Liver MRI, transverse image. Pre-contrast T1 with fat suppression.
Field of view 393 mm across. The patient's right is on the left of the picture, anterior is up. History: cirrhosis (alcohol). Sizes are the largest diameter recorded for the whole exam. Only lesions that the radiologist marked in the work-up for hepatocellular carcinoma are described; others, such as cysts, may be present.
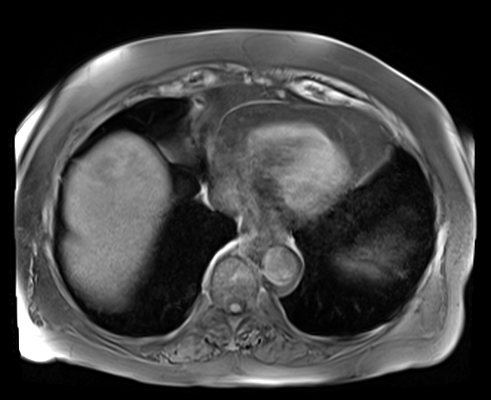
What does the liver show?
57 mm segment VIII observation. It has nearly the same signal as the liver on pre-contrast T1. This slice passes off its center.
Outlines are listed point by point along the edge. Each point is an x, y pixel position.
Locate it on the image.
The outline of the observation runs through 116,139 135,149 134,171 129,177 123,178 121,180 101,180 90,173 90,164 98,157 100,157 104,150 109,147.
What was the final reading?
Reading of the full exam: LR-5 (definitely HCC). HCC by imaging criteria.